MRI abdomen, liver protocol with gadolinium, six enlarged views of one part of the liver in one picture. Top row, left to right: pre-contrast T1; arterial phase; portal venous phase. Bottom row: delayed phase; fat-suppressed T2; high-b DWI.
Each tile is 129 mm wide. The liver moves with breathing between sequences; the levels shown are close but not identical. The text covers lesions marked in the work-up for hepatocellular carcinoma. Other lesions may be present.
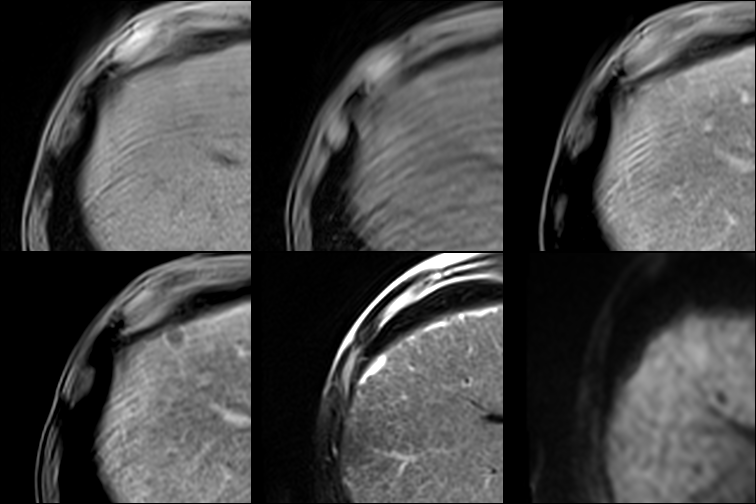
Findings: There is a 17 mm segment 8 lesion. It is brighter than the liver in the arterial phase. It is partly darker than the liver in the portal venous phase (subtle washout) and is bordered by an enhancing capsule. It is darker than the liver in the delayed phase (washout). It has no correlate on pre-contrast T1 or on T2. It is cut away from its widest part on these views.
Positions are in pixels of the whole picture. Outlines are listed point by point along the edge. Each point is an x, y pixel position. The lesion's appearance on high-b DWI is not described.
Outline of the lesion on the delayed phase tile: (169, 325) (182, 327) (182, 336) (186, 341) (182, 351) (168, 349) (162, 343) (162, 335).
IMPRESSION: 17 mm segment 8 lesion. LI-RADS LR-5. Diagnosed as hepatocellular carcinoma on imaging.